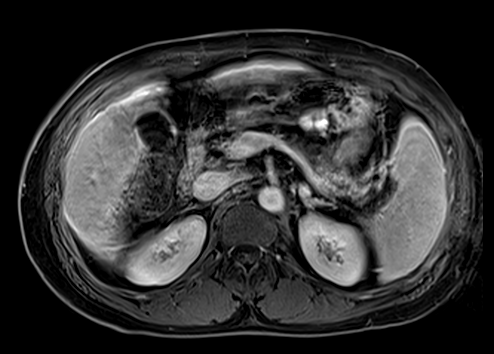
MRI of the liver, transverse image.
Delayed phase T1 with fat suppression.
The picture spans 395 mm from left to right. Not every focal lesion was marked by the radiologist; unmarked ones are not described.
Nodule in segment 5. It has nearly the same signal as the liver in the delayed phase.
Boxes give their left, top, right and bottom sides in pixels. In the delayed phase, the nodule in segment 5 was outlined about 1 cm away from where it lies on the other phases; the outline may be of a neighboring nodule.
The nodule lies within left=107, top=106, right=116, bottom=116.